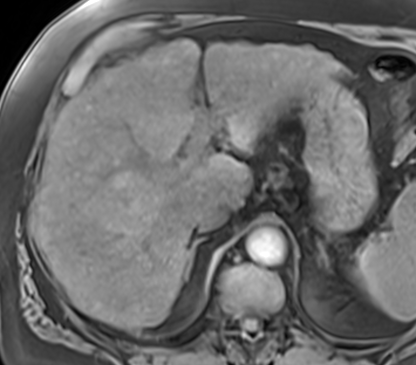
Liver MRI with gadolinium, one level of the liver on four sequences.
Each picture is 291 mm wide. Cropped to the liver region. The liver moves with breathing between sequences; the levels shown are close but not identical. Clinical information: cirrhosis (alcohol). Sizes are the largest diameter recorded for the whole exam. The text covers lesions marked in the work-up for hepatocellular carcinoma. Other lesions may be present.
Image 1 of 4: Fat-suppressed T1 before contrast. A lesion of 14 mm in segment 5 is brighter than the liver on pre-contrast T1.
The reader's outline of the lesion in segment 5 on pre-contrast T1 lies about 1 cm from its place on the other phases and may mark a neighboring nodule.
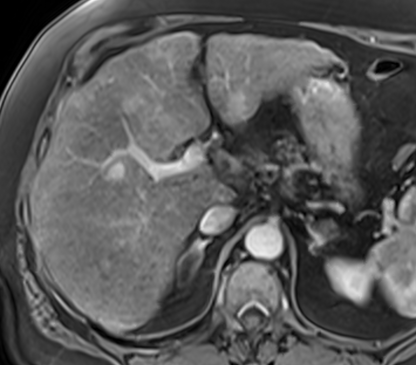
Image 2 of 4: Arterial phase T1 with fat suppression. The lesion in segment 5 is hyperenhancing in the arterial phase.
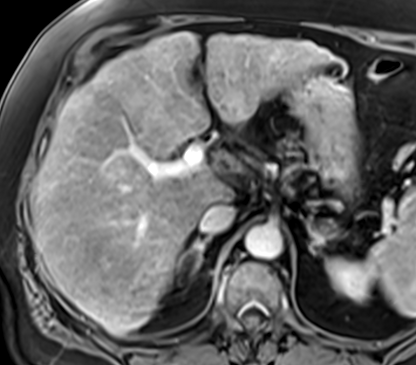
Image 3 of 4: T1 fat-sat after contrast, portal venous phase. The lesion in segment 5 is about isointense to the liver in the portal venous phase.
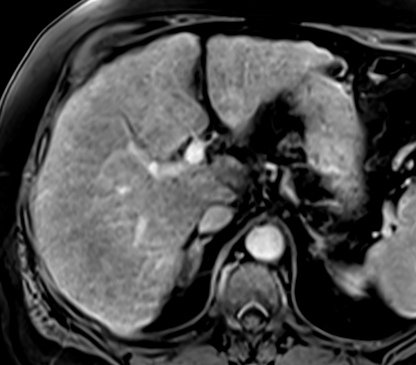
Image 4 of 4: T1 fat-sat after contrast, delayed phase. The lesion in segment 5 is about isointense to the liver in the delayed phase and has an enhancing capsule.
{"findings": "The radiologist also recorded washout, which is at most subtle on these images.", "impression": "14 mm segment 5 lesion. LI-RADS category LR-5 (definitely HCC). Diagnosed as hepatocellular carcinoma on imaging. Another marked finding is a 25 mm segment 3 lesion (LR-5, HCC by imaging). A further lesion of 15 mm in segment 4 is also in view (LR-4, presumed dysplastic nodule). Also in view: an 11 mm segment 7 lesion (LR-3, presumed dysplastic nodule)."}